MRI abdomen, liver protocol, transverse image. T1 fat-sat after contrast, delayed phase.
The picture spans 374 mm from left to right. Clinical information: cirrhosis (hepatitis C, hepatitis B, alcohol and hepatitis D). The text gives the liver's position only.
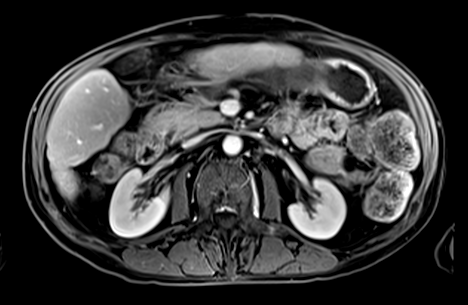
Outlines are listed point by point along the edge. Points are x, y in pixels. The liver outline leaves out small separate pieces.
Liver outline: (90, 68) (108, 69) (114, 80) (119, 83) (128, 95) (128, 108) (114, 135) (100, 149) (87, 155) (71, 171) (62, 171) (60, 169) (56, 169) (48, 162) (45, 151) (45, 134) (50, 124) (53, 122) (53, 118) (56, 116) (57, 106) (65, 87) (76, 75). Another part of it: (231, 44) (291, 46) (300, 50) (301, 55) (295, 61) (288, 64) (276, 65) (274, 67) (267, 68) (257, 68) (255, 70) (236, 74) (210, 74) (200, 67) (197, 67) (195, 61) (197, 59) (198, 52) (201, 49) (205, 47) (229, 46).